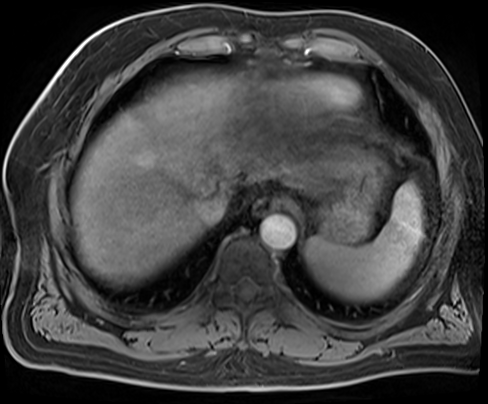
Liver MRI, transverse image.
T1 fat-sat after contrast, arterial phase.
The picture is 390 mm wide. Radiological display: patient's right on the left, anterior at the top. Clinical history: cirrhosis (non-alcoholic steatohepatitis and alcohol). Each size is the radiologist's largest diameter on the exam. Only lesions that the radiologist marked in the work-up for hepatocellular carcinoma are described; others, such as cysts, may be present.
FINDINGS: A 1.5 cm lesion in segment 8 is seen. It is hyperenhancing in the arterial phase.
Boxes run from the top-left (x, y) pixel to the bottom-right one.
Bounding box of the lesion: (140, 151) to (154, 168).
Conclusion: Reading of the full exam: LR-3 (intermediate probability of malignancy). The radiologist's working diagnosis was a dysplastic nodule.